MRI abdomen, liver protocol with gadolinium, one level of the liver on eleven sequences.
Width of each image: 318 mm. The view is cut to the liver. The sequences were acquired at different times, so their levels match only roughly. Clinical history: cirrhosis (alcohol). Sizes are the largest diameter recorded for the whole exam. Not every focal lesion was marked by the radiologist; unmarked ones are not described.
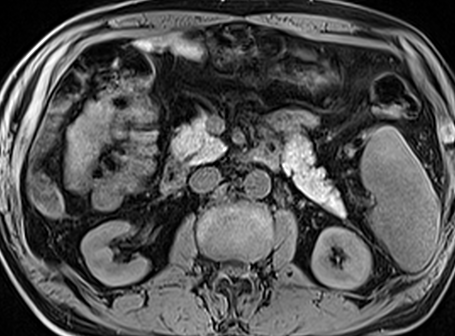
Image 1: Fat-suppressed T1 before contrast. A 2.3 cm segment 6 lesion is hypointense on pre-contrast T1.
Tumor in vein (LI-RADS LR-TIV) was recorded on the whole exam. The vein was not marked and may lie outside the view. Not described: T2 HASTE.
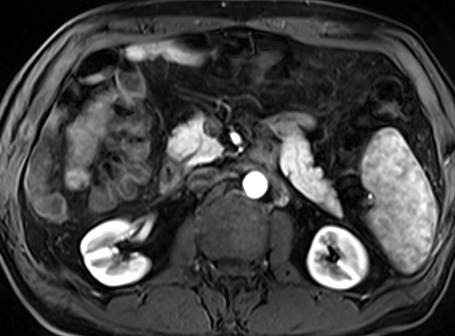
Image 2: Arterial phase, first of three in one breath-hold.
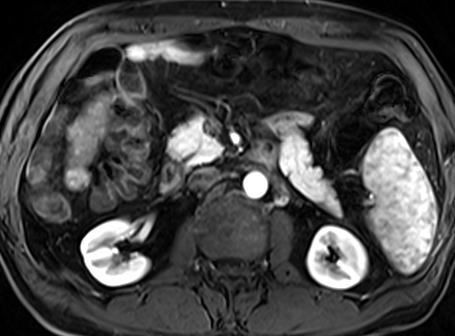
Image 3: Second of three arterial acquisitions.
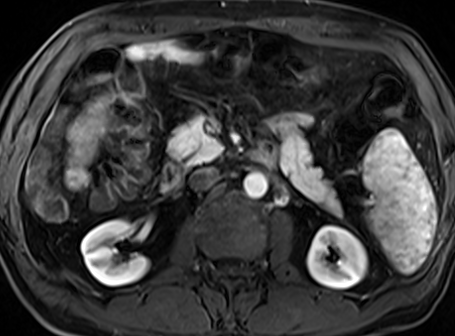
Image 4: Arterial phase, third of three in one breath-hold. The lesion enhances more than the liver in the arterial phase.
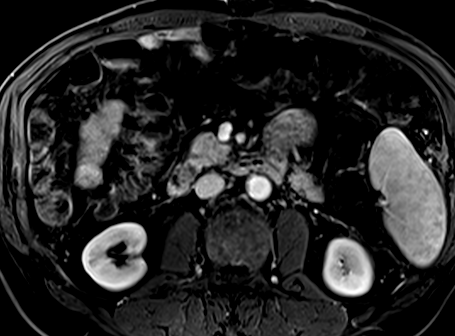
Image 5: Portal venous phase T1 with fat suppression. The lesion is about isointense to the liver in the portal venous phase.
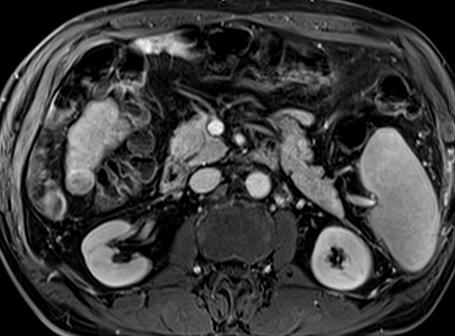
Image 6: Delayed phase T1 with fat suppression. The lesion is darker than the liver in the delayed phase (washout).
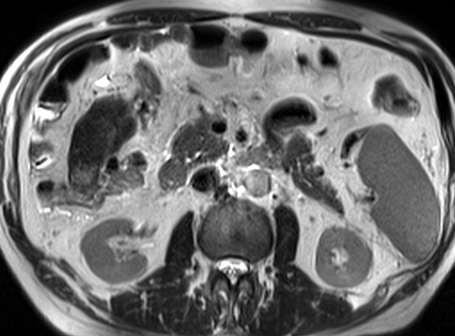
Image 7: T2 HASTE.
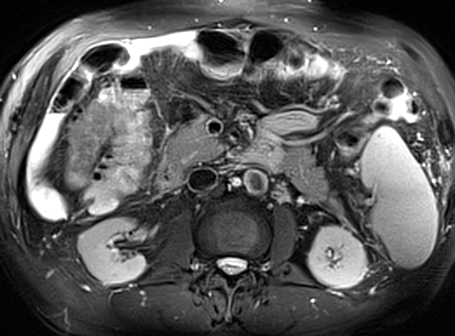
Image 8: T2 with fat suppression. The lesion is slightly brighter than the liver on T2.
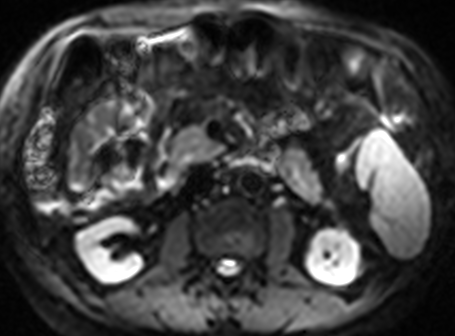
Image 9: DWI at low b-value, b50.
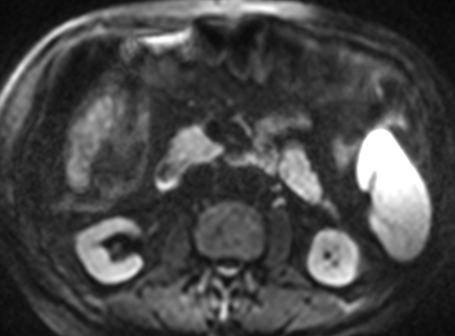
Image 10: Diffusion-weighted, high b-value, b800. The lesion is hyperintense on high b-value diffusion.
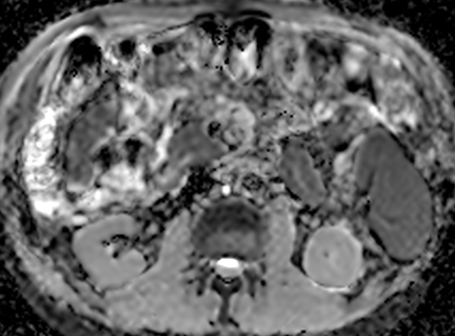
Image 11: ADC map. The lesion can be seen on the ADC map.
Description: An enhancing capsule was recorded for this lesion.
IMPRESSION: 2.3 cm lesion in segment 6. Recorded as hepatocellular carcinoma.